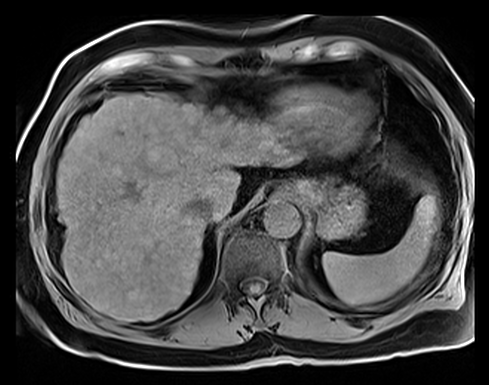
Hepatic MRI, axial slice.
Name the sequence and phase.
Unenhanced T1 fat-sat.
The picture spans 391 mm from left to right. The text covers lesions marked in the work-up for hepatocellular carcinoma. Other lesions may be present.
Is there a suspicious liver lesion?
This image shows a lesion of 31 mm in segment 4. It is about isointense to the liver on pre-contrast T1.
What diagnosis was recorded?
With all sequences, the radiologist's category is LR-5, definitely HCC. HCC by imaging criteria.